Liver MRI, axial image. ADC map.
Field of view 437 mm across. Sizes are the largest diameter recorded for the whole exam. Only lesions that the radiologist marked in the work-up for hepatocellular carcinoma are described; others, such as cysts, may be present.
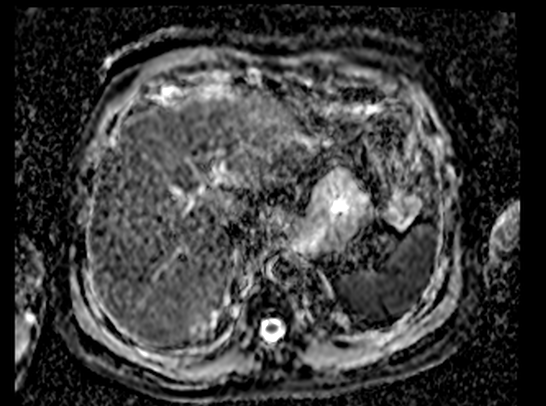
IMPRESSION: No HCC was found on this exam. Known cirrhosis.